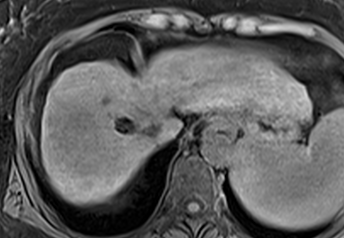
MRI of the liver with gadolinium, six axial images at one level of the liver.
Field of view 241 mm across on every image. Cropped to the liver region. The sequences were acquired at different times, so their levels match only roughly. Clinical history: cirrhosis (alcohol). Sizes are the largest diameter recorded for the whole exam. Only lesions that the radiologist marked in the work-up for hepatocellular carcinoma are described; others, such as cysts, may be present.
Image 1 of 6: Fat-suppressed T1 before contrast. The lesion of 1.1 cm in segment 8 is not visible on pre-contrast T1.
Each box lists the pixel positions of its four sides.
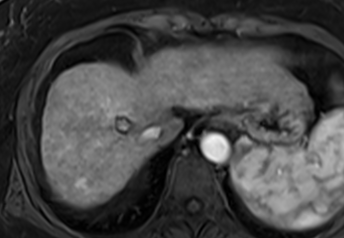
Image 2 of 6: Fat-suppressed T1, arterial phase. The lesion shows arterial phase hyperenhancement. The lesion lies within left=75, top=177, right=86, bottom=187.
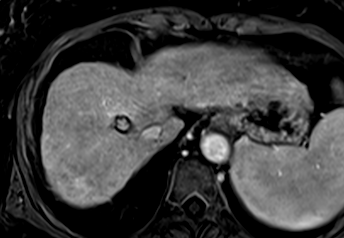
Image 3 of 6: T1 fat-sat after contrast, portal venous phase. The lesion remains hyperintense to the liver in the portal venous phase without washout and shows no capsule. Position of the lesion: left=75, top=178, right=84, bottom=188.
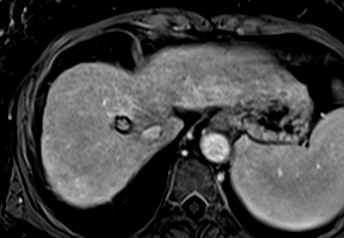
Image 4 of 6: Fat-suppressed T1, delayed phase. The lesion does not wash out in the delayed phase. Bounding box of the lesion: left=77, top=178, right=86, bottom=187.
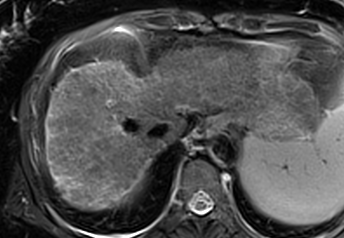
Image 5 of 6: T2 fat-sat. The lesion cannot be told from the liver on T2.
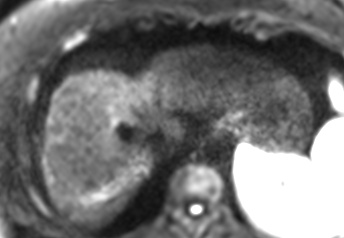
Image 6 of 6: Diffusion-weighted, high b-value (b = 800 s/mm²). The lesion has no correlate on high b-value diffusion.
Findings: Seen only after contrast and without washout or capsule, it fits nodule-like arterial phase hyperenhancement (NAPH).
IMPRESSION: Lesion of 1.1 cm in segment 8. Major LI-RADS features recorded: arterial phase hyperenhancement. LI-RADS LR-3. The radiologist's working diagnosis was a dysplastic nodule.